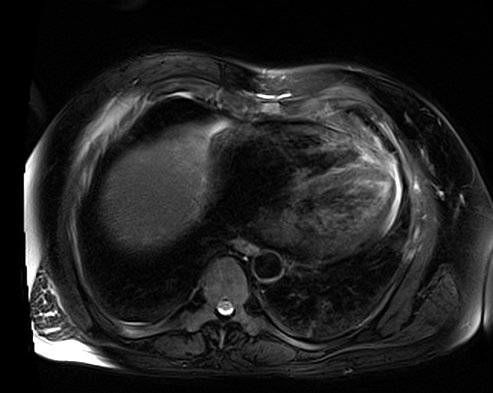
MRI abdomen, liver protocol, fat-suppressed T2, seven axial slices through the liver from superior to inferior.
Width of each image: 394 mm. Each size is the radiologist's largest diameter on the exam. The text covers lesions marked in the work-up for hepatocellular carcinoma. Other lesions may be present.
1.
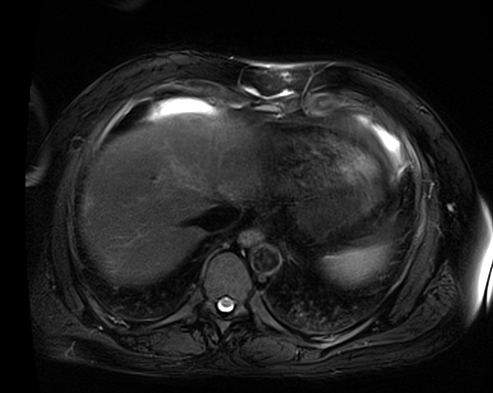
2.
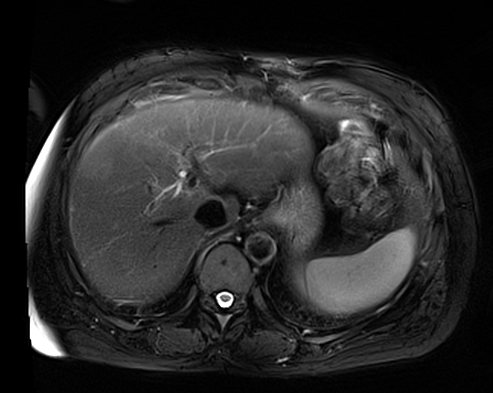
3. A 35 mm segment 8 observation is mildly hyperintense on T2.
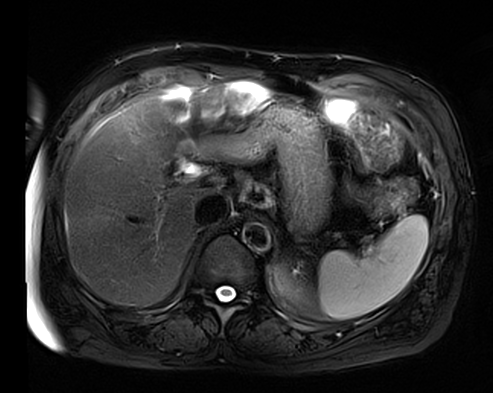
4.
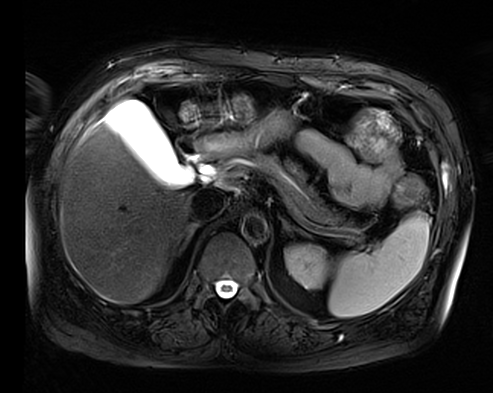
5.
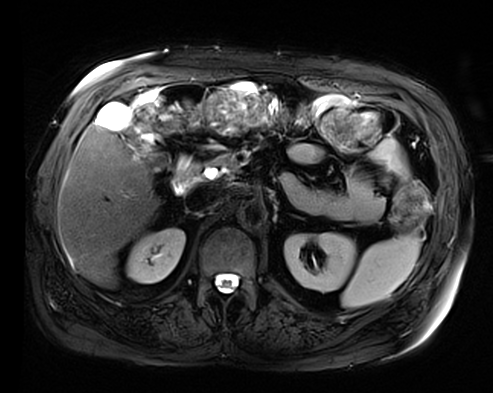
6.
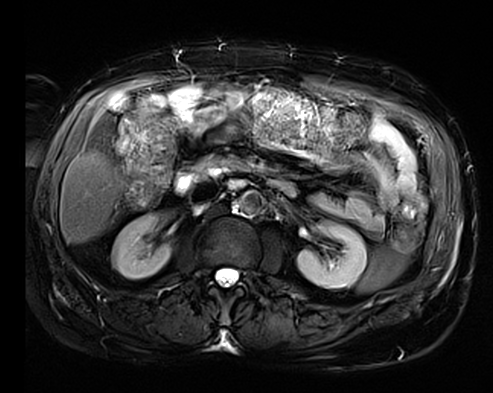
7.
{"findings": "The 9 mm observation in segment 8 is not visible on T2. The 9 mm observation in segment 4 is not visible on T2.", "impression": "Three lesions marked on this exam: 9 mm segment 8 observation, LR-4, presumed dysplastic nodule; 9 mm observation in segment 4, LR-4, presumed dysplastic nodule; observation of 35 mm in segment 8, LR-5, biopsy-proven HCC. Single tumor, early stage by the Barcelona criteria. The liver is cirrhotic. The radiologist recorded moderate cirrhotic distortion."}